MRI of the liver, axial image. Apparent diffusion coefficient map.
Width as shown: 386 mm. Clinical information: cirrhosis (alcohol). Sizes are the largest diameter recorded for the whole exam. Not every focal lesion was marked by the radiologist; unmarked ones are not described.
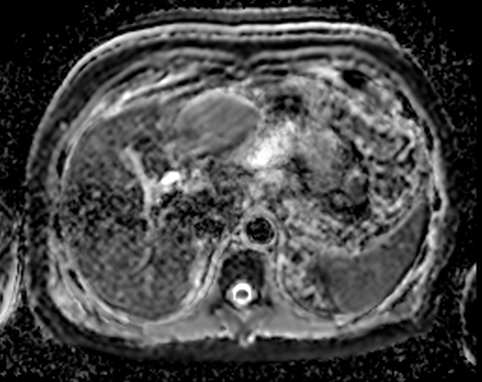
{"findings": "There is an observation of 62 mm in segments II and III. It is visible on the ADC map.",
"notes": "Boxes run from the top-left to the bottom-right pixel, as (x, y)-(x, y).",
"position": "Bounding box of the observation: (178, 99)-(257, 155).", "impression": "With all sequences, the radiologist's category is LR-5 (definitely HCC). Diagnosed as hepatocellular carcinoma on imaging."}